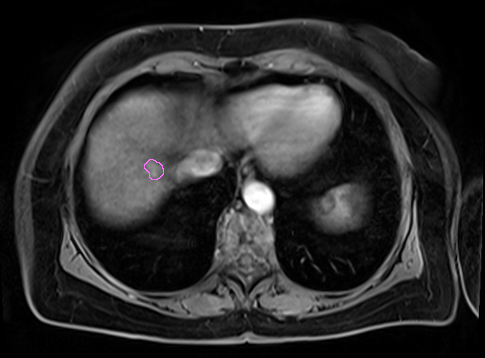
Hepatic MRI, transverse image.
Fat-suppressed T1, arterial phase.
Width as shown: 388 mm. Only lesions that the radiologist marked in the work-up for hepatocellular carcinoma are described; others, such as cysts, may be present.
Description: There is a lesion of 1.3 cm in segment VIII. It is hyperenhancing in the arterial phase.
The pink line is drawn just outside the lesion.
Summary: With all sequences, the radiologist's category is LI-RADS category LR-3 (intermediate probability of malignancy). Recorded as a presumed dysplastic nodule; not diagnosed as HCC.